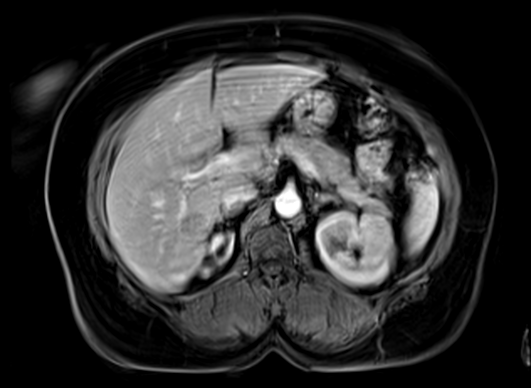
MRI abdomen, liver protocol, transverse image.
Fat-suppressed T1, portal venous phase.
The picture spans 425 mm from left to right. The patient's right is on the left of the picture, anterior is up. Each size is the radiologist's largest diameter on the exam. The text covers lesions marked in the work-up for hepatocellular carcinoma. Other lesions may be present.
30 mm lesion in segment 7. It washes out in the portal venous phase.
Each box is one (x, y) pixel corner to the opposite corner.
Bounding box of the lesion: (182, 213) to (207, 238).